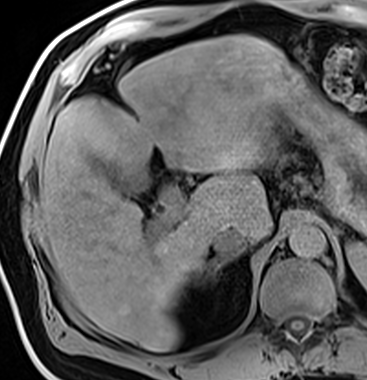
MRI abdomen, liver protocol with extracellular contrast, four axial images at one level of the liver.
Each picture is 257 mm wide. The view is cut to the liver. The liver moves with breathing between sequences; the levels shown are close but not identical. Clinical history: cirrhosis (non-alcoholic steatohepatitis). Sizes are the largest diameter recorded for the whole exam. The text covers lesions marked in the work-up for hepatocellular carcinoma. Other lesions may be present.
(1/4) Pre-contrast T1 with fat suppression. A mass of 32 mm in segment IV is visible on pre-contrast T1.
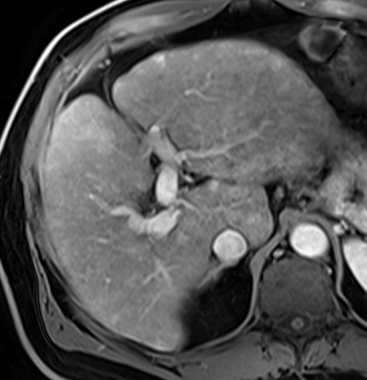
(2/4) Arterial phase T1 with fat suppression. The mass is brighter than the liver in the arterial phase.
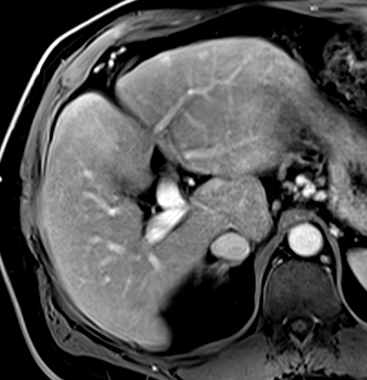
(3/4) T1 fat-sat after contrast, portal venous phase. The mass remains hyperintense to the liver in the portal venous phase without washout.
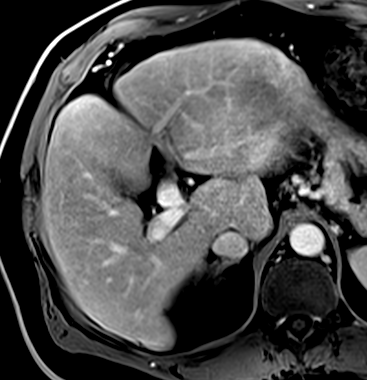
(4/4) Fat-suppressed T1, delayed phase. The mass shows subtle washout in the delayed phase.
An enhancing capsule in the delayed phase was recorded for this lesion. LI-RADS LR-5. Diagnosed as hepatocellular carcinoma on imaging.